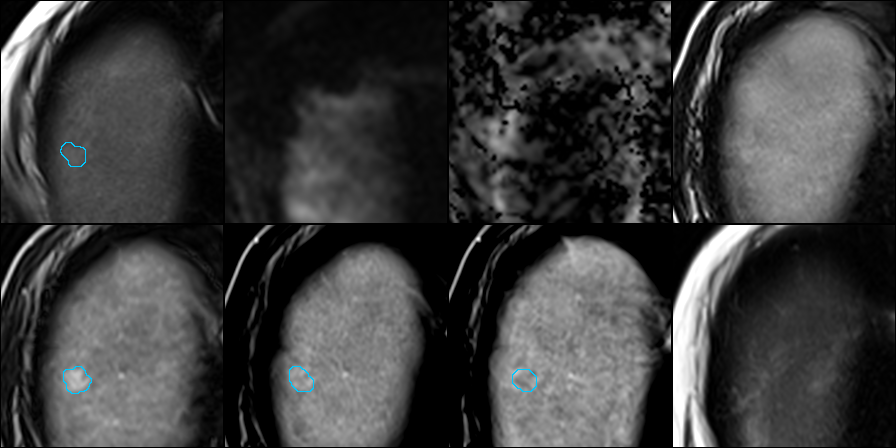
Liver MRI with an extracellular gadolinium agent, a panel of eight enlarged axial views of the same region.
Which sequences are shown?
Tiles from left to right. Upper row: fat-suppressed T2; high-b DWI; ADC map; pre-contrast T1. Lower row: arterial phase; portal venous phase; delayed phase; T2 HASTE.
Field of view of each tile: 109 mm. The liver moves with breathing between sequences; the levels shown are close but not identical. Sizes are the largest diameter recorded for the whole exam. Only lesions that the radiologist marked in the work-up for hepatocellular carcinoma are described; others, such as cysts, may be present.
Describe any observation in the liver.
This image shows a 1.4 cm nodule in segment 7. It is slightly brighter than the liver on T2. It shows arterial phase hyperenhancement. It is about isointense to the liver in the portal venous phase and has an enhancing capsule. It shows subtle washout in the delayed phase. It has no correlate on high b-value diffusion.
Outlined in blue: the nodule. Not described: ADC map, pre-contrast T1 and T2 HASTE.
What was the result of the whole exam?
1.4 cm segment 7 nodule. LR-5, definitely HCC. HCC by imaging criteria.